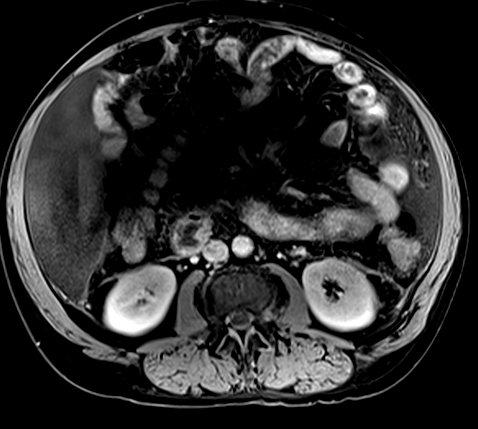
MRI abdomen, liver protocol, transverse image.
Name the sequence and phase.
T1 fat-sat after contrast, portal venous phase.
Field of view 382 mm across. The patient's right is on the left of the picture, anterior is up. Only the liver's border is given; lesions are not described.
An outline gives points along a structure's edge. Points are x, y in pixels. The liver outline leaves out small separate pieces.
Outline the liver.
The outline of the liver runs through (84, 160) (91, 160) (93, 162) (96, 184) (98, 186) (98, 196) (89, 214) (86, 214) (82, 210) (81, 163).